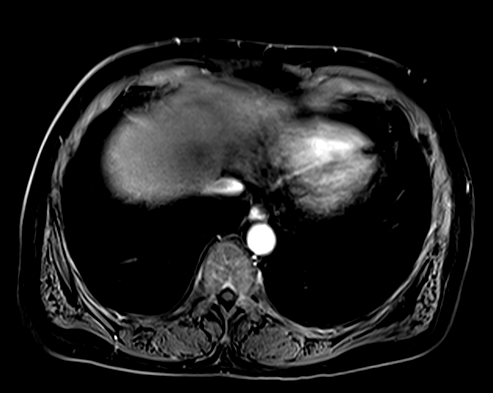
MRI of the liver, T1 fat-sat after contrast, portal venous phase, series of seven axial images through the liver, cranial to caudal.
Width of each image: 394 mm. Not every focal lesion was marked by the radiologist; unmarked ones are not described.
Image 1 of 7
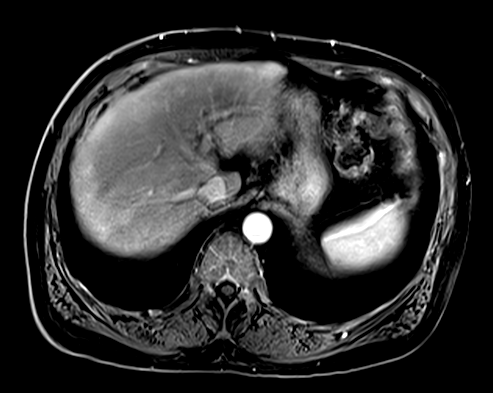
Image 2 of 7: A lesion of 9 mm in segment IV is about isointense to the liver in the portal venous phase and shows no capsule.
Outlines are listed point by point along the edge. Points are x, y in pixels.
Outline of the lesion in segment IV: (178, 86) (182, 90) (182, 96) (177, 97) (175, 94) (175, 89).
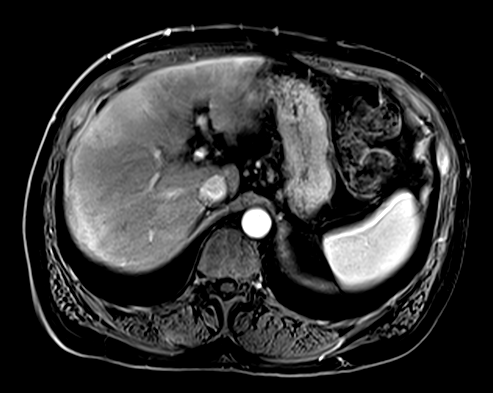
Image 3 of 7: A lesion of 3.5 cm in segment VIII is brighter than the liver in the portal venous phase and has no enhancing capsule. Outline of the 35 mm lesion in segment VIII: (102, 113) (115, 113) (120, 118) (120, 141) (108, 148) (96, 148) (94, 146) (89, 146) (85, 143) (82, 143) (80, 140) (85, 135) (89, 125).
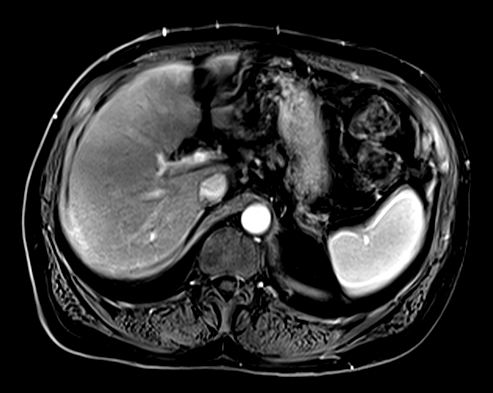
Image 4 of 7: A 9 mm segment VIII lesion is about isointense to the liver in the portal venous phase and shows no capsule. The outline of the 9 mm lesion in segment VIII runs through (116, 190) (121, 193) (121, 198) (113, 198) (113, 193).
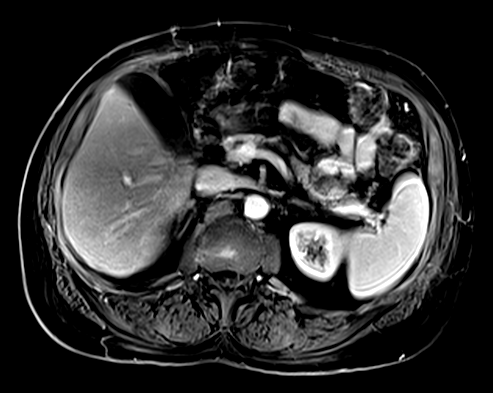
Image 5 of 7
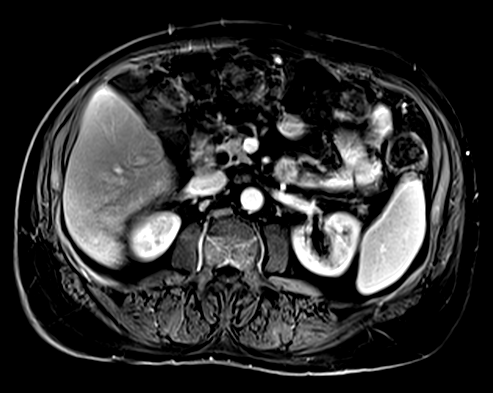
Image 6 of 7
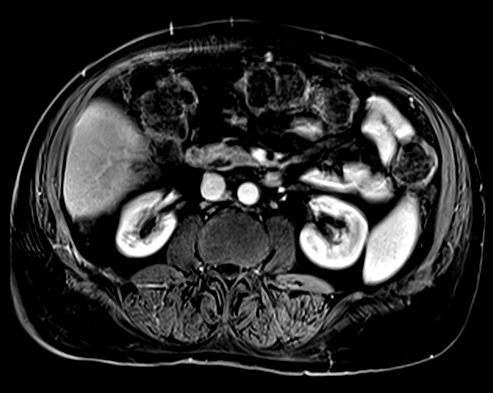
Image 7 of 7
Marked on the whole exam (three): lesion of 3.5 cm in segment VIII, LR-5, biopsy-proven HCC; lesion of 9 mm in segment IV, LR-4, presumed dysplastic nodule; 9 mm segment VIII lesion, LR-4, presumed dysplastic nodule. Recorded pattern: single tumor; Barcelona criteria: early stage. The liver is cirrhotic. Background liver as recorded for the exam: moderate cirrhotic distortion.